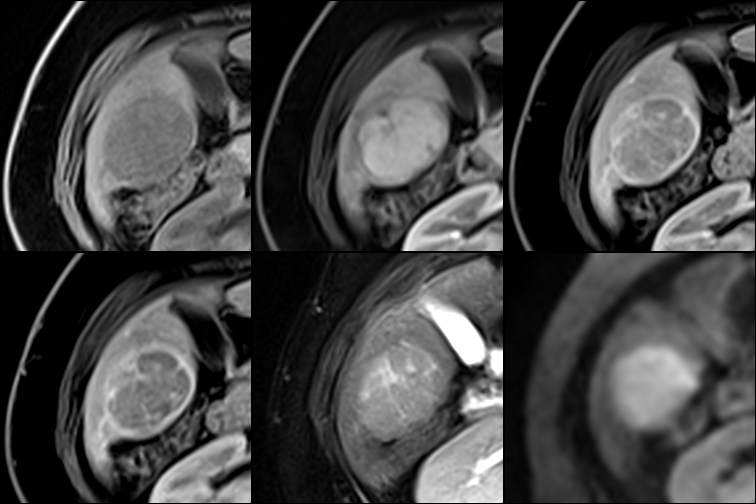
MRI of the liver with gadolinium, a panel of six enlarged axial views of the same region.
Tiles from left to right. Upper row: pre-contrast T1; arterial phase; portal venous phase. Lower row: delayed phase; fat-suppressed T2; high-b DWI.
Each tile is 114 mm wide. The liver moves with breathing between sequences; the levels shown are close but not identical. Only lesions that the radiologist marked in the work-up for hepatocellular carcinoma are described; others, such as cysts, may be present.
{"findings": "There is a 47 mm segment 5 lesion. It has low signal on pre-contrast T1. It enhances more than the liver in the arterial phase. It shows washout in the portal venous phase and has an enhancing capsule. It shows washout in the delayed phase. It has high signal on T2. It is brighter than the liver on high b-value diffusion.",
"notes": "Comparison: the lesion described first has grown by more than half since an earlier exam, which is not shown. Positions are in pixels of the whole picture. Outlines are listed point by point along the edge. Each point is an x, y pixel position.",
"position": "On the delayed phase tile, the outline of the lesion runs through 149,347 171,348 189,366 192,390 189,401 181,406 175,420 160,430 141,435 117,425 106,400 106,382 126,360.", "impression": "47 mm lesion in segment 5. Further features on the exam: mosaic architecture. LI-RADS LR-5. Tissue diagnosis: well differentiated HCC."}